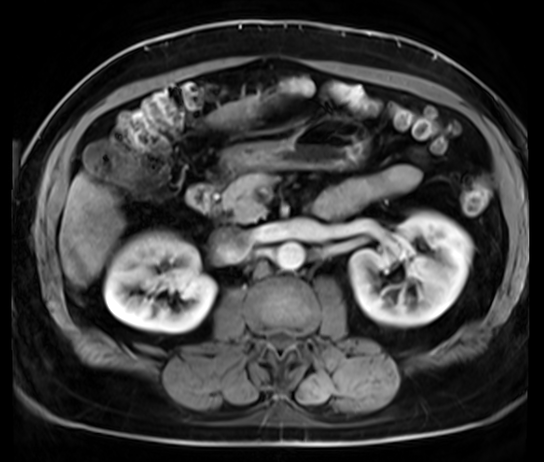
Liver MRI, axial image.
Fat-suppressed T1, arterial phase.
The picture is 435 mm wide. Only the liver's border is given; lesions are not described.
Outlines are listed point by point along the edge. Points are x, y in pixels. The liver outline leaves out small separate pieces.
The liver's border passes through 81,174 90,181 106,188 109,196 116,201 119,207 122,222 118,236 109,247 102,270 87,285 77,281 68,273 62,257 62,233 67,204 73,183 77,176. A separate part of the liver in this plane: 254,99 257,100 258,108 255,111 231,122 224,124 212,124 207,118 221,109 246,103.